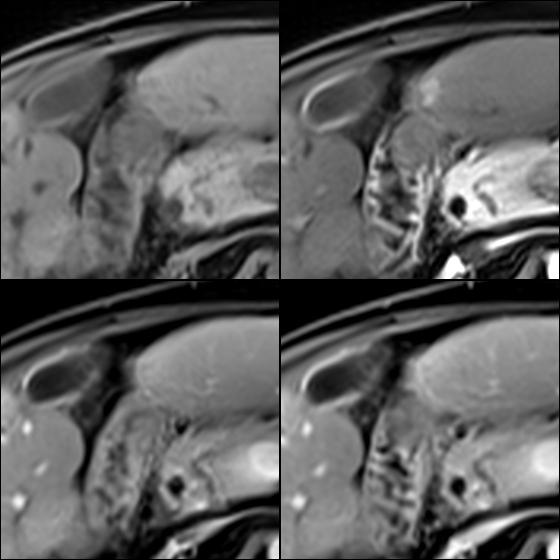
Hepatic MRI with gadolinium, four enlarged views of one part of the liver in one picture.
Top row, left to right: pre-contrast T1; arterial phase. Bottom row: portal venous phase; delayed phase.
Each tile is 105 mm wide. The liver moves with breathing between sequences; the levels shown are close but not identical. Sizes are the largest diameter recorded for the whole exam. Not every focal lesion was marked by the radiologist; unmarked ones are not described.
FINDINGS: There is a 1.2 cm segment III lesion. It has nearly the same signal as the liver on pre-contrast T1. It shows arterial phase hyperenhancement. It is not visible in the portal venous phase or in the delayed phase.
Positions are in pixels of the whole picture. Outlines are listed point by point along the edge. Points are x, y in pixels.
Outline of the 12 mm lesion in segment III on the arterial phase tile: (430, 75) (438, 77) (438, 95) (430, 106) (425, 106) (420, 102) (420, 82).
Conclusion: 1.2 cm lesion in segment III. Major features: arterial phase hyperenhancement. LR-4, probably HCC. The major features alone give LR-3; ancillary features allow a step up to LR-4. Recorded as a presumed dysplastic nodule; not diagnosed as HCC. A further 2.6 cm segment III lesion is also in view (LR-5, biopsy-proven HCC).